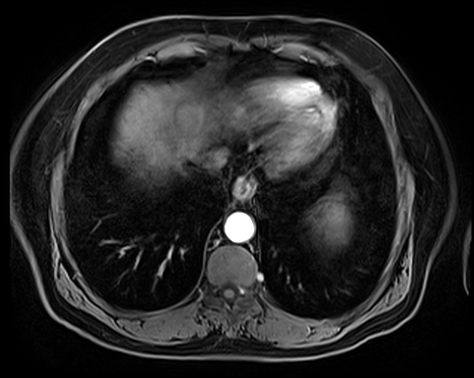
Liver MRI, axial image.
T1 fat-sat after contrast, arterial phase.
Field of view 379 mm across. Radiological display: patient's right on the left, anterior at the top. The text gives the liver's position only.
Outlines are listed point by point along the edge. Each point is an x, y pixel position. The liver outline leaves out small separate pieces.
Liver outline: 156,87 176,87 183,90 207,114 211,116 214,122 211,130 211,141 199,150 189,152 182,156 178,160 174,169 157,168 140,158 123,156 117,150 118,134 124,117 130,107 139,98 139,96.